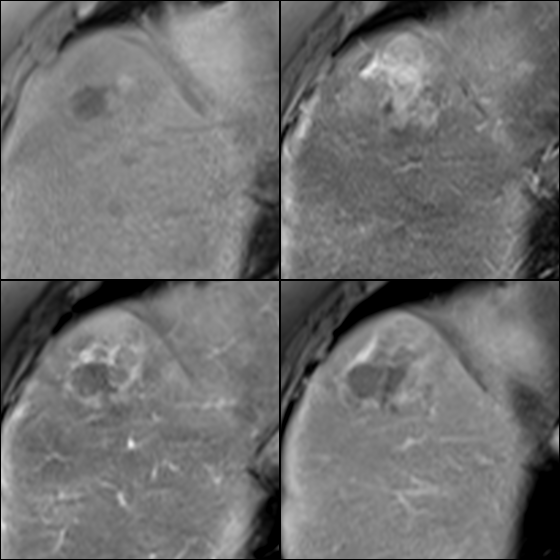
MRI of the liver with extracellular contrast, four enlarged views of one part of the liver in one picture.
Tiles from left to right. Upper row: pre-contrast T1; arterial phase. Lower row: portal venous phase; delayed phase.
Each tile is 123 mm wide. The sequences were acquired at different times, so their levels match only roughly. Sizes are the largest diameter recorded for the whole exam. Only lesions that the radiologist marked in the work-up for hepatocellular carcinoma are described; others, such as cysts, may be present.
{"findings": "This image shows a lesion of 57 mm in segment 8. It is about isointense to the liver on pre-contrast T1. It is hyperenhancing in the arterial phase. It is about isointense to the liver in the portal venous phase. It is darker than the liver in the delayed phase (washout) and is bordered by an enhancing capsule.",
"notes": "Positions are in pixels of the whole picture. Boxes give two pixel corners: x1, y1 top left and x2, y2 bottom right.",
"position": "Position of the lesion on the arterial phase tile: x1=343 y1=35 x2=437 y2=131. On the pre-contrast T1 tile, the lesion lies within x1=65 y1=34 x2=156 y2=125.", "impression": "57 mm segment 8 lesion. Major features: arterial phase hyperenhancement, washout and an enhancing capsule. Further features on the exam: mosaic architecture and fat in the lesion. LI-RADS LR-5. Diagnosed as hepatocellular carcinoma on imaging."}